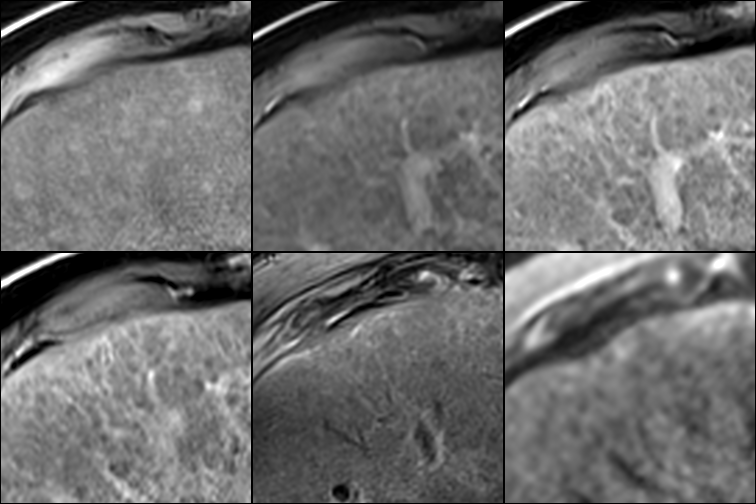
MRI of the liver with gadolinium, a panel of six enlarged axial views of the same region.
Top row, left to right: pre-contrast T1; arterial phase; portal venous phase. Bottom row: delayed phase; fat-suppressed T2; high-b DWI.
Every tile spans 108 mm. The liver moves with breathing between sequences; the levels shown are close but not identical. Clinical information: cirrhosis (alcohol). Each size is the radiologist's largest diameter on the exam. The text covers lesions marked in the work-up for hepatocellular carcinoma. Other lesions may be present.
Summary: No hepatocellular carcinoma was diagnosed in this patient.